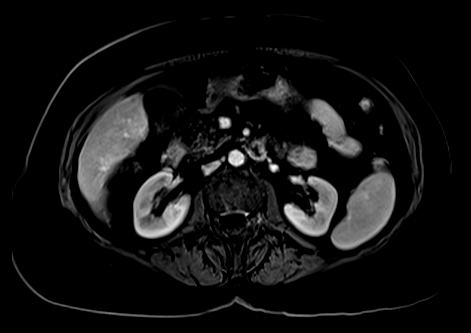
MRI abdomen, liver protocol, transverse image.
Portal venous phase T1 with fat suppression.
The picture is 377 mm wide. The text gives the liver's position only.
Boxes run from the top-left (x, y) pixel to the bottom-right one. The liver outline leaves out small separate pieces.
The liver lies within (78, 95) to (145, 221).